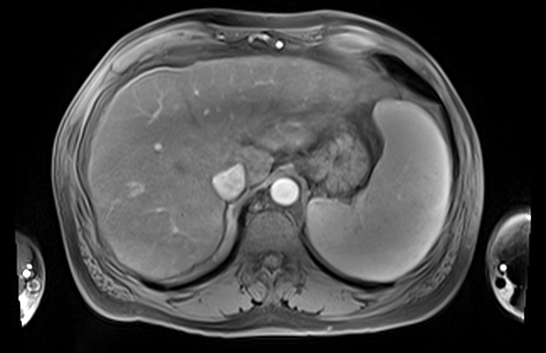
Hepatic MRI, axial image.
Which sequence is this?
Arterial phase T1 with fat suppression.
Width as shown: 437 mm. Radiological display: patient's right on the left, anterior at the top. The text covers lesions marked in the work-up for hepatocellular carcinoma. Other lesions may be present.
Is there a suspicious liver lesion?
This image shows a lesion of 18 mm in segment VII. It enhances more than the liver in the arterial phase.
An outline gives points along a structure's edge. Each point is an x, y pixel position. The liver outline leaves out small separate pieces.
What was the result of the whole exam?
Reading of the full exam: LR-5, definitely HCC. Diagnosed as hepatocellular carcinoma on imaging.
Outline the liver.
Liver outline: (264, 57) (313, 57) (317, 61) (324, 62) (328, 66) (340, 69) (350, 76) (350, 79) (353, 81) (352, 96) (338, 113) (306, 142) (296, 147) (276, 150) (266, 158) (263, 168) (259, 174) (259, 179) (249, 182) (244, 192) (244, 202) (234, 211) (233, 222) (227, 236) (224, 237) (211, 261) (202, 266) (199, 271) (193, 275) (187, 276) (183, 280) (170, 281) (168, 283) (163, 283) (160, 286) (153, 286) (146, 283) (134, 272) (126, 261) (123, 261) (119, 257) (114, 242) (111, 241) (111, 237) (108, 236) (94, 219) (94, 215) (92, 213) (92, 128) (98, 114) (102, 112) (104, 106) (113, 94) (126, 81) (162, 62) (200, 61) (202, 59) (262, 59).